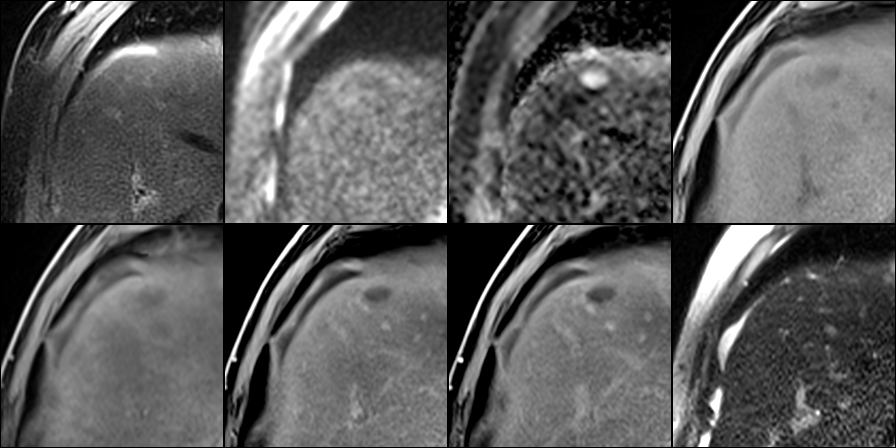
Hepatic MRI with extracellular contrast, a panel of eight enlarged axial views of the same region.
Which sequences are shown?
Tiles from left to right. Upper row: fat-suppressed T2; high-b DWI; ADC map; pre-contrast T1. Lower row: arterial phase; portal venous phase; delayed phase; T2 HASTE.
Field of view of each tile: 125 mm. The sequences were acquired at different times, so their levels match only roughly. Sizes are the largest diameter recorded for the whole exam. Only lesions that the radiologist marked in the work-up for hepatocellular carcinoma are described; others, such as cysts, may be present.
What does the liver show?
No hepatocellular carcinoma was diagnosed in this patient. The liver is cirrhotic.